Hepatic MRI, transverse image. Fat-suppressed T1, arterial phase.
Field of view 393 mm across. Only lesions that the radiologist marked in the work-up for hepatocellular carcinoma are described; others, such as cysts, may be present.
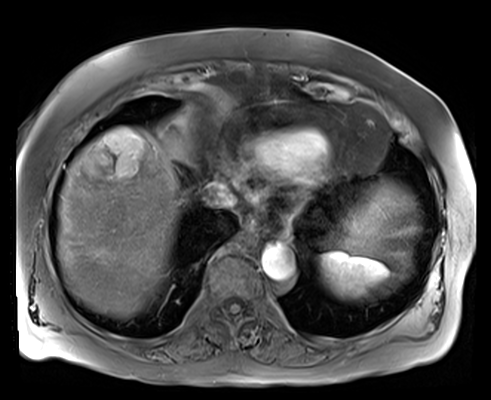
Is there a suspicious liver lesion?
A 57 mm lesion in segment 8 is seen. It enhances more than the liver in the arterial phase.
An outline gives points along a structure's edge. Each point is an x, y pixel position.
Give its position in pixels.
The outline of the lesion runs through 123,126 129,127 140,135 146,144 138,171 134,175 124,175 117,180 89,181 84,176 82,168 87,153 104,135.
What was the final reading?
With all sequences, the radiologist's category is LI-RADS category LR-5 (definitely HCC). HCC by imaging criteria.